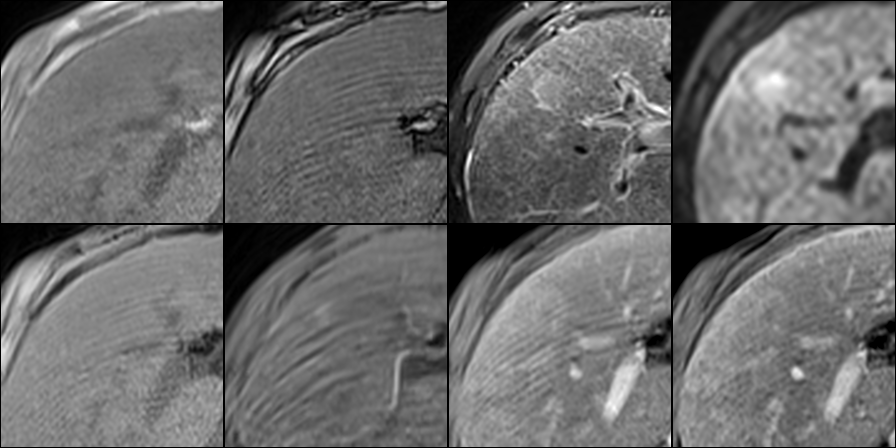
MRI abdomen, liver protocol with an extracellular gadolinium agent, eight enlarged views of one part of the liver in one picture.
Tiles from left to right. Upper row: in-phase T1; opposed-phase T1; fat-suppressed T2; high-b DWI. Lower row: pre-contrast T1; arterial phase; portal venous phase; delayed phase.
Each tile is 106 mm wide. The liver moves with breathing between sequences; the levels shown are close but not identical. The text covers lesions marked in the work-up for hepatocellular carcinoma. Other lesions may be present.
Findings: There is a 2.2 cm segment 5 lesion. It is slightly brighter than the liver on T2. It has high signal on high b-value diffusion. It is hyperenhancing in the arterial phase. It has nearly the same signal as the liver in the portal venous phase and has an enhancing capsule. It shows subtle washout in the delayed phase. It is not visible on pre-contrast T1. These views pass off its widest part.
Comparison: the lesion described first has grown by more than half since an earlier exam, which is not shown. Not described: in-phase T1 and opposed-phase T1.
Conclusion: 2.2 cm lesion in segment 5. LR-5 (definitely HCC). Biopsy: poorly differentiated hepatocellular carcinoma.